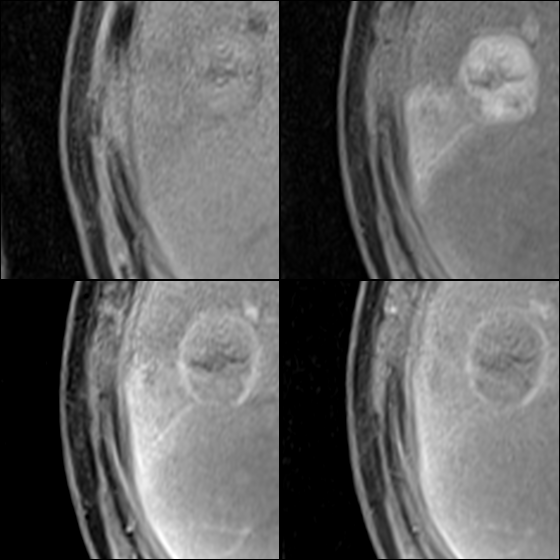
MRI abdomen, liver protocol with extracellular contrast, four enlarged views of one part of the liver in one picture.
Top row, left to right: pre-contrast T1; arterial phase. Bottom row: portal venous phase; delayed phase.
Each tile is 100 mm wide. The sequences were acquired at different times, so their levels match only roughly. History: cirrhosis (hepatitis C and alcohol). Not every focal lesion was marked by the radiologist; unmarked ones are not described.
- Findings: This image shows a 2.1 cm segment VIII nodule. It is about isointense to the liver on pre-contrast T1. It is hyperenhancing in the arterial phase. It has nearly the same signal as the liver in the portal venous phase and has an enhancing capsule. It shows subtle washout in the delayed phase.
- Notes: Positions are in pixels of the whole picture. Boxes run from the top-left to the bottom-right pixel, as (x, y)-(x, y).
- Position: On the portal venous phase tile, the 21 mm nodule in segment VIII lies within (135, 368)-(172, 405). On the arterial phase tile, the 21 mm nodule in segment VIII lies within (415, 88)-(452, 125).
- Impression: 2.1 cm nodule in segment VIII. Major features: arterial phase hyperenhancement, washout and an enhancing capsule. LR-5, definitely HCC. Diagnosed as hepatocellular carcinoma on imaging. A further 3.7 cm segment VIII mass is also in view (LR-5, biopsy-proven HCC).